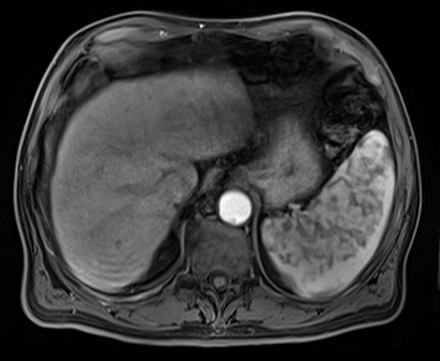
MRI abdomen, liver protocol, axial slice.
T1 fat-sat after contrast, arterial phase.
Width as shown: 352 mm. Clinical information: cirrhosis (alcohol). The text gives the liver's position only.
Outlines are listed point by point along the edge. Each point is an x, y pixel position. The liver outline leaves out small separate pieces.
Liver outline: (174, 75) (235, 77) (249, 103) (248, 133) (240, 144) (226, 151) (221, 151) (219, 153) (184, 154) (184, 158) (193, 170) (193, 179) (179, 169) (169, 169) (157, 180) (160, 192) (166, 197) (171, 205) (171, 212) (169, 214) (169, 220) (166, 224) (165, 230) (154, 244) (150, 256) (138, 273) (123, 282) (99, 279) (90, 276) (71, 264) (65, 257) (60, 247) (59, 231) (54, 212) (53, 176) (68, 130) (78, 119) (81, 113) (114, 84) (149, 80) (151, 78) (158, 77) (171, 77).